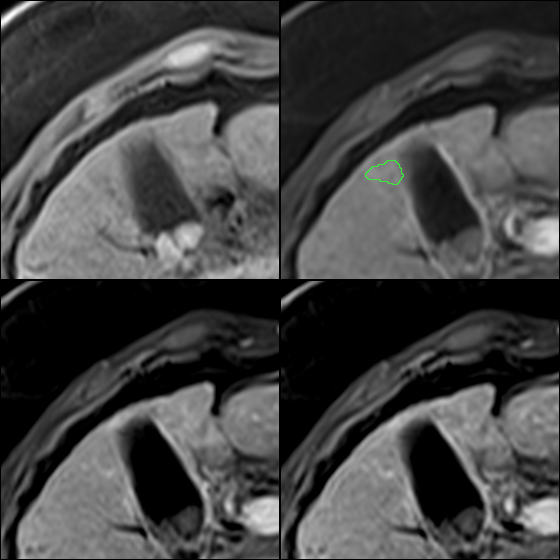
Hepatic MRI with gadolinium, a panel of four enlarged axial views of the same region.
Tiles from left to right. Upper row: pre-contrast T1; arterial phase. Lower row: portal venous phase; delayed phase.
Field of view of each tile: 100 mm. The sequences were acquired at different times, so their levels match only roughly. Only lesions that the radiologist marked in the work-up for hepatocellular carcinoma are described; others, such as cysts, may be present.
{"findings": "This image shows a lesion of 13 mm in segment 5. It enhances more than the liver in the arterial phase. It cannot be told from the liver on pre-contrast T1, in the portal venous phase or in the delayed phase.",
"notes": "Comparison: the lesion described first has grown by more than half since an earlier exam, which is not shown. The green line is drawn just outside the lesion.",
"impression": "13 mm segment 5 lesion. Major LI-RADS features recorded: arterial phase hyperenhancement and threshold growth. LR-4 (probably HCC). The major features alone would give LR-5; the radiologist chose one step lower. Biopsy: well differentiated hepatocellular carcinoma."}